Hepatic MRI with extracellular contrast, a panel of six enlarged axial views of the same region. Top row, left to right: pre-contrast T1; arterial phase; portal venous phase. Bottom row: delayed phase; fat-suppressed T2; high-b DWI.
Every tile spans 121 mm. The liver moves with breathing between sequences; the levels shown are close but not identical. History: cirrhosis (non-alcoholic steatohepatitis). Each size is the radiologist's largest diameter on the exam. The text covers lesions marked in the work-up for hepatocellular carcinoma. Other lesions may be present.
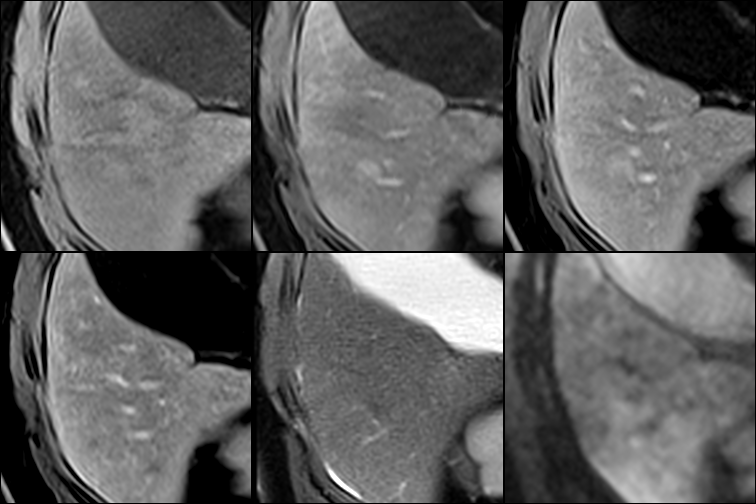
FINDINGS: There is a 21 mm lesion in segment 6. It has nearly the same signal as the liver on pre-contrast T1. It is hyperenhancing in the arterial phase. It does not wash out in the portal venous phase and has no enhancing capsule. It has no correlate in the delayed phase, on T2 or on high b-value diffusion.
Summary: Lesion of 21 mm in segment 6. LR-3 (intermediate probability of malignancy). The major features alone would give LR-4; the radiologist chose one step lower. Recorded as a presumed dysplastic nodule; not diagnosed as HCC.